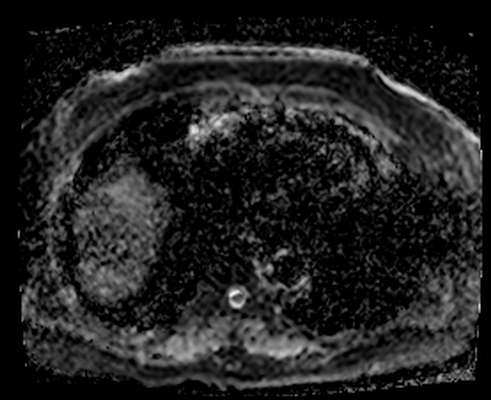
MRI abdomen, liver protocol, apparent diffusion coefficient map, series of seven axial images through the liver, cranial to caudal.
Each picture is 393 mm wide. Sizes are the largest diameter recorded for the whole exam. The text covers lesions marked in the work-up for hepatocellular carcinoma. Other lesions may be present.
Image 1
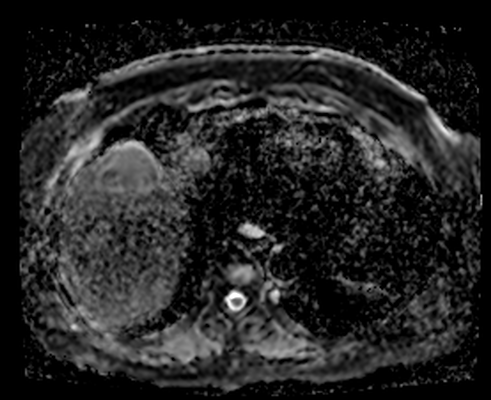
Image 2: A mass of 57 mm in segment VIII is bright on the ADC map.
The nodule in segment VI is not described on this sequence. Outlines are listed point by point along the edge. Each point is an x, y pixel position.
Outline of the 57 mm mass in segment VIII: (128, 141) (135, 141) (157, 161) (159, 182) (151, 193) (101, 193) (92, 182) (92, 177) (98, 164) (108, 152) (122, 146).
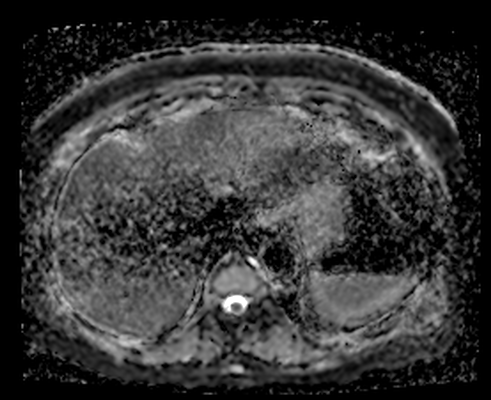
Image 3
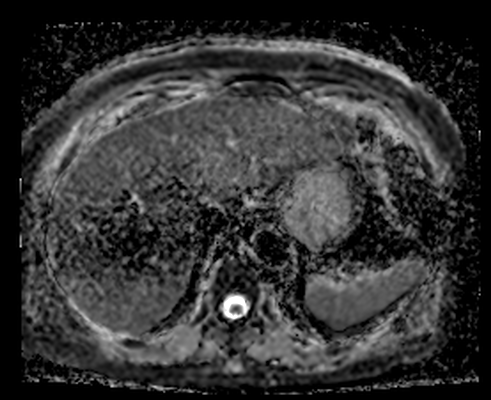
Image 4
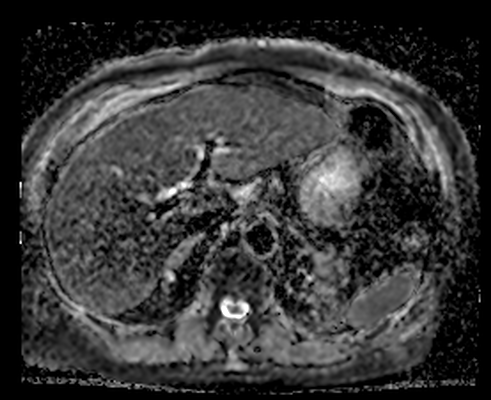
Image 5
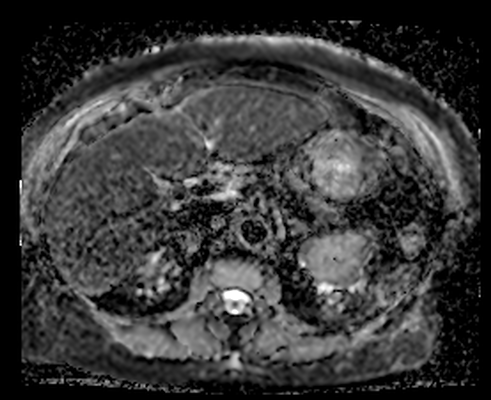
Image 6
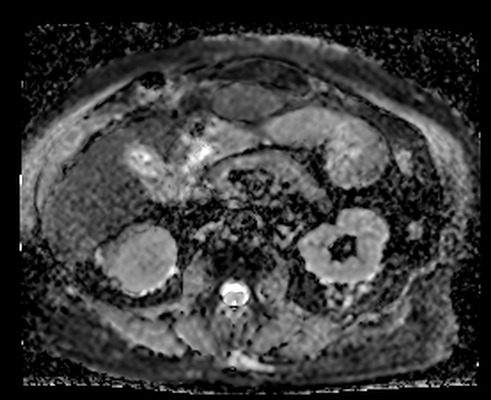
Image 7
The 16 mm segment VII nodule has no correlate on the ADC map. The 13 mm nodule in segment VIII cannot be told from the liver on the ADC map. Four lesions marked on this exam: 12 mm nodule in segment VI, LR-5, HCC by imaging; mass of 57 mm in segment VIII, LR-5, HCC by imaging; 16 mm segment VII nodule, LR-5, HCC by imaging; 13 mm segment VIII nodule, LR-5, HCC by imaging. Multiple tumors, beyond early stage by the Barcelona criteria. Background: cirrhosis. Background liver as recorded for the exam: mild cirrhotic distortion.